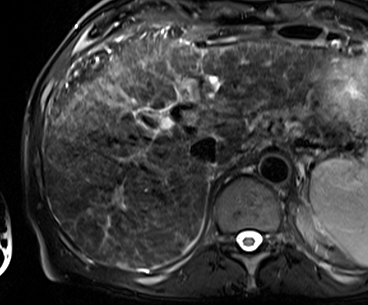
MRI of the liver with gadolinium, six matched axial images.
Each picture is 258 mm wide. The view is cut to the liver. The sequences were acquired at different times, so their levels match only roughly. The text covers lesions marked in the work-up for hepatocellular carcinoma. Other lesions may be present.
Image 1 of 6: T2 with fat suppression.
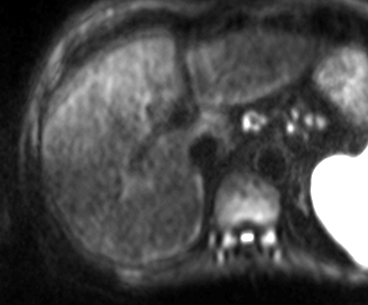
Image 2 of 6: Diffusion-weighted, high b-value, b600.
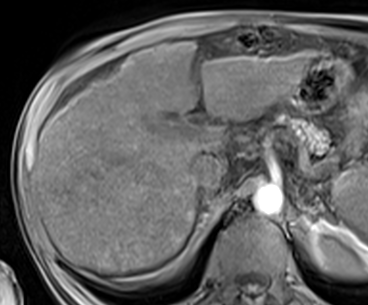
Image 3 of 6: Unenhanced T1 fat-sat.
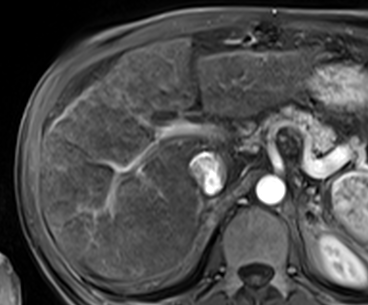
Image 4 of 6: Fat-suppressed T1, arterial phase.
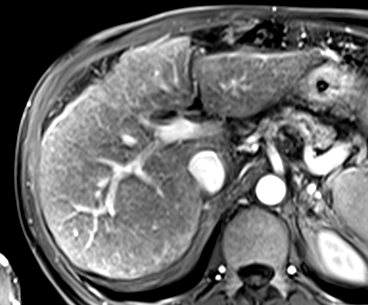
Image 5 of 6: Fat-suppressed T1, portal venous phase.
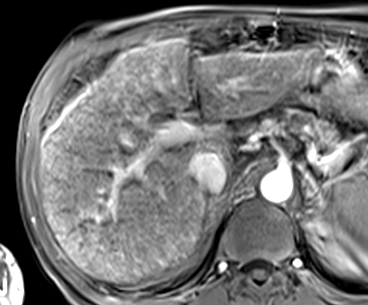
Image 6 of 6: Fat-suppressed T1, delayed phase.
This patient had no HCC. Background: cirrhosis.